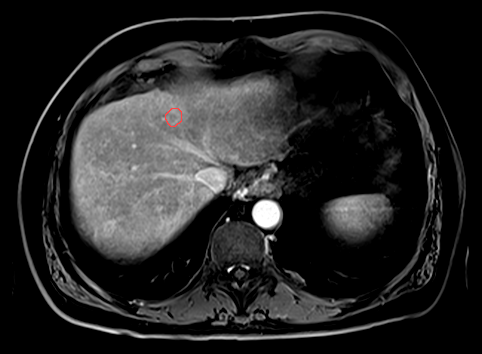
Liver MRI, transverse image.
T1 fat-sat after contrast, delayed phase.
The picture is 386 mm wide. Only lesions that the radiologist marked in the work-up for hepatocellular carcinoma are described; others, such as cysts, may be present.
- Findings: There is a 12 mm segment IV lesion. It is about isointense to the liver in the delayed phase and is bordered by an enhancing capsule. Washout in the delayed phase was recorded for this lesion and is subtle at most on this image.
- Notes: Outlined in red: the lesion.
- Impression: On the whole exam it was read as LI-RADS LR-5. Diagnosed as hepatocellular carcinoma on imaging.